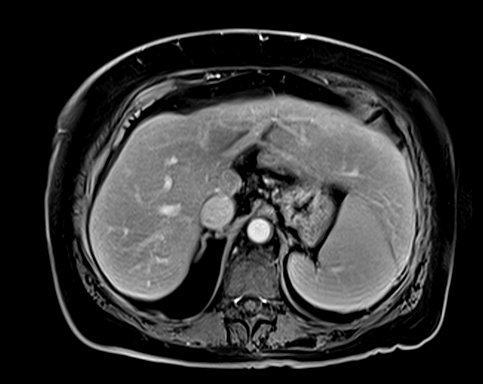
Hepatic MRI, axial slice.
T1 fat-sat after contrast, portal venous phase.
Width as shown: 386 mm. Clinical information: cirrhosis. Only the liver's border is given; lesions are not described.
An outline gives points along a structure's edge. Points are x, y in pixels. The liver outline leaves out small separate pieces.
The outline of the liver runs through 276,101 291,101 310,107 323,108 342,116 356,126 382,136 395,147 404,166 411,203 411,239 401,268 399,269 397,265 393,242 384,220 358,192 329,178 299,172 279,171 259,164 258,160 268,146 268,140 273,132 273,122 269,120 257,135 230,157 230,171 239,180 238,188 234,192 227,193 217,187 193,209 193,215 199,229 193,236 184,266 177,279 166,290 153,294 132,293 117,285 104,271 96,257 90,237 90,221 121,155 138,132 147,123 154,120 169,117 190,119 213,110 240,108 246,105 267,104.